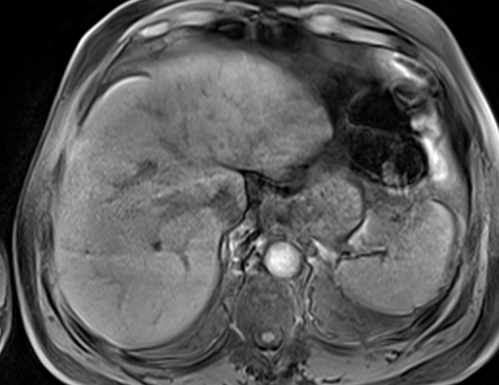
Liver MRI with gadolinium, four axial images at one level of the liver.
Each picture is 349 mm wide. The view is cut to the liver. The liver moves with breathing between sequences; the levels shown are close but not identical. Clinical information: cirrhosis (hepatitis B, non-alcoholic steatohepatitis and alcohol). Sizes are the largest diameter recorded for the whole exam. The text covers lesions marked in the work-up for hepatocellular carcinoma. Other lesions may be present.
Image 1: Pre-contrast T1 with fat suppression.
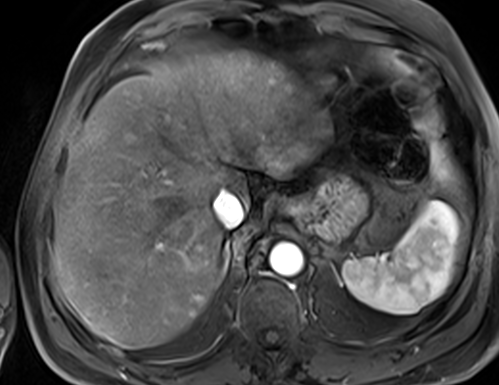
Image 2: Arterial phase T1 with fat suppression.
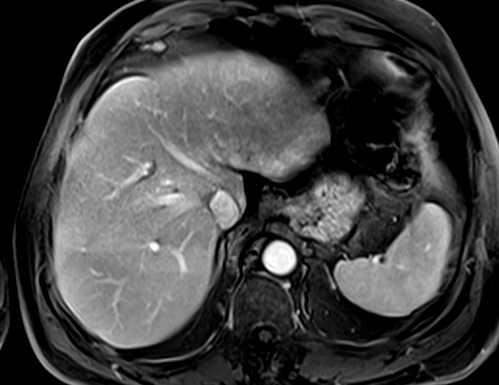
Image 3: Portal venous phase T1 with fat suppression.
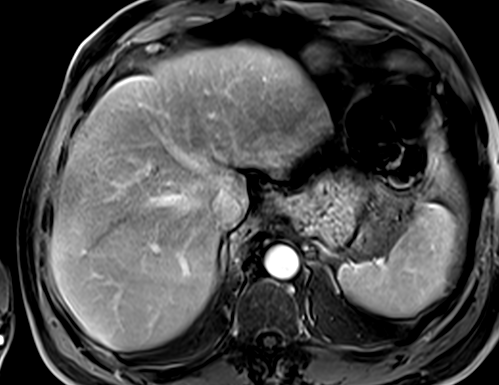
Image 4: Fat-suppressed T1, delayed phase.
No hepatocellular carcinoma was diagnosed in this patient.